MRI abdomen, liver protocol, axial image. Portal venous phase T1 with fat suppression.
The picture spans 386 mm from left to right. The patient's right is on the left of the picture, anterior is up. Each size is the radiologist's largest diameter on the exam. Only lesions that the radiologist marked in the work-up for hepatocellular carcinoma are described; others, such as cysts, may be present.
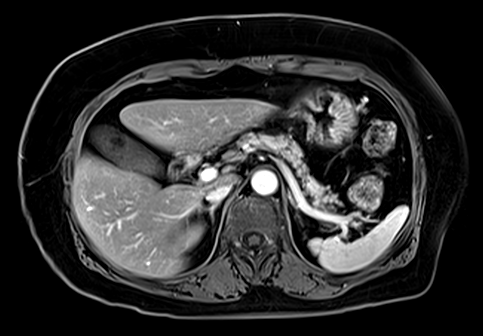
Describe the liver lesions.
No HCC was found on this exam. Chronic liver disease without cirrhosis.
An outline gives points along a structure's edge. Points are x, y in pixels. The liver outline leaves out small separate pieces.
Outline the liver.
The outline of the liver runs through (86, 155) (96, 160) (111, 164) (123, 172) (136, 173) (144, 176) (154, 182) (161, 190) (171, 185) (193, 185) (200, 188) (212, 182) (219, 181) (227, 176) (235, 175) (237, 178) (229, 183) (221, 184) (210, 191) (181, 219) (178, 226) (178, 234) (174, 241) (175, 252) (180, 261) (180, 269) (177, 273) (172, 275) (156, 275) (154, 273) (147, 273) (134, 269) (127, 264) (118, 261) (112, 255) (105, 252) (84, 227) (75, 209) (74, 173) (80, 158) (83, 158). Another part of it: (239, 100) (246, 102) (263, 102) (276, 108) (267, 111) (258, 119) (248, 123) (240, 129) (237, 129) (229, 137) (224, 138) (202, 150) (194, 150) (192, 148) (173, 150) (171, 148) (162, 147) (150, 138) (142, 135) (121, 118) (121, 114) (128, 106) (138, 105) (140, 103) (236, 102).